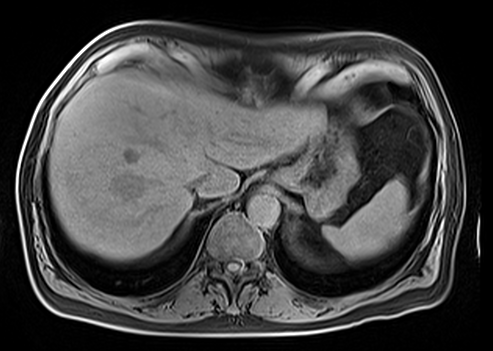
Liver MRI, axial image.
Fat-suppressed T1 before contrast.
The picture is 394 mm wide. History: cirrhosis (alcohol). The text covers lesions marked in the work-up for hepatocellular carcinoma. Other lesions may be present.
- Findings: A 3.0 cm segment VII mass is seen. It has low signal on pre-contrast T1.